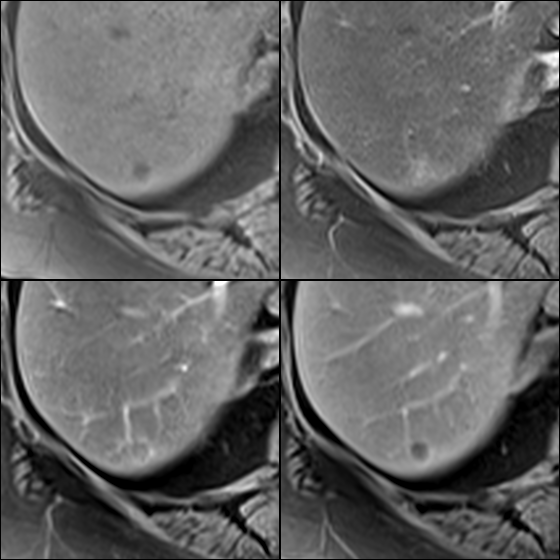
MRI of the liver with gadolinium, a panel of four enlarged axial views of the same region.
Tiles from left to right. Upper row: pre-contrast T1; arterial phase. Lower row: portal venous phase; delayed phase.
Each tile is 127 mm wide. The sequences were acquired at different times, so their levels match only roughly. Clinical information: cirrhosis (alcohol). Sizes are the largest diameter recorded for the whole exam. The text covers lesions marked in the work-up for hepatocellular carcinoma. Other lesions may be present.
Reading: This image shows a 16 mm segment VII nodule. It is visible on pre-contrast T1. It shows arterial phase hyperenhancement. It is about isointense to the liver in the portal venous phase and has an enhancing capsule. It shows washout in the delayed phase.
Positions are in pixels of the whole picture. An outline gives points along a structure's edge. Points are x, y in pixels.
Outline of the nodule on the portal venous phase tile: 137,440 151,445 149,461 145,465 139,464 129,451 132,443.
Conclusion: 16 mm segment VII nodule. Major LI-RADS features recorded: arterial phase hyperenhancement, washout and an enhancing capsule. Further features on the exam: fat in the lesion. LR-5, definitely HCC. HCC by imaging criteria.